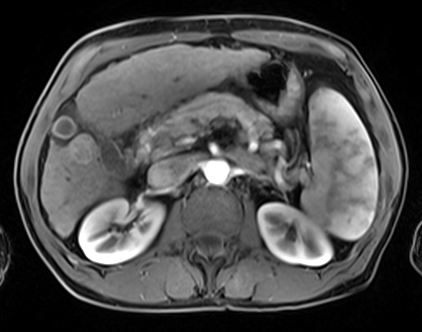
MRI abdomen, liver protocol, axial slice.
Fat-suppressed T1, arterial phase.
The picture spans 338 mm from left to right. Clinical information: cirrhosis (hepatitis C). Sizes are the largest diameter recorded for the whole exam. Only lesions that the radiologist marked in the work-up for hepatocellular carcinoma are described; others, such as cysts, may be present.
{"findings": "Observation of 29 mm in segment 5. It is hyperintense in the arterial phase.",
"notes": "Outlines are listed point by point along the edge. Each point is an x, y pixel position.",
"position": "The outline of the observation runs through (82, 134) (88, 134) (91, 136) (95, 146) (95, 157) (86, 165) (74, 162) (68, 148) (70, 142).", "impression": "With all sequences, the radiologist's category is LI-RADS LR-5. Biopsy showed well differentiated hepatocellular carcinoma."}